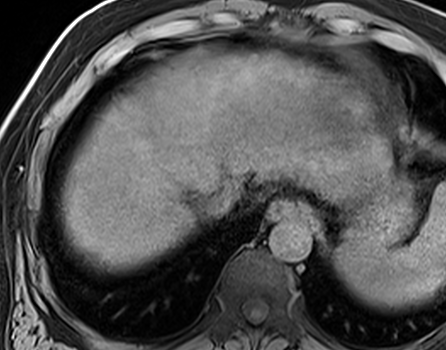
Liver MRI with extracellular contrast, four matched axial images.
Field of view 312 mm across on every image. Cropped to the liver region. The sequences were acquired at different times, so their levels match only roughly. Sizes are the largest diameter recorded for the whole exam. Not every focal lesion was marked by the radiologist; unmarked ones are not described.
(1/4) Pre-contrast T1 with fat suppression. A 1.5 cm observation in segment VIII is slightly brighter than the liver on pre-contrast T1.
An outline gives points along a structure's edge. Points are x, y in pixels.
The outline of the observation runs through 139,140 145,140 147,142 149,146 147,151 140,153 135,149 135,144.
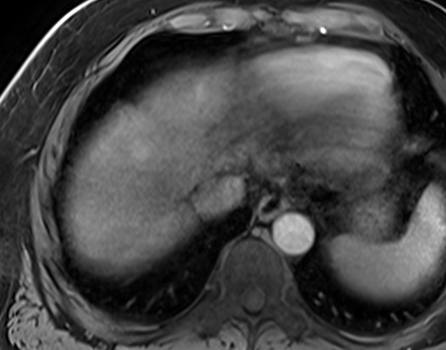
(2/4) Fat-suppressed T1, arterial phase. The observation shows arterial phase hyperenhancement. Outline of the observation: 136,143 141,143 147,148 149,154 146,158 138,159 135,157 133,147.
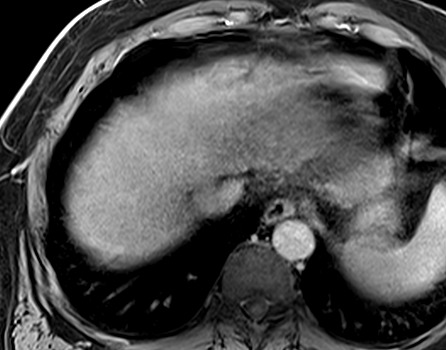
(3/4) Portal venous phase T1 with fat suppression. The observation is not visible in the portal venous phase.
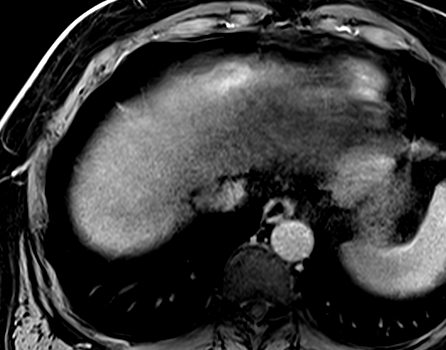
(4/4) Delayed phase T1 with fat suppression. The observation has no correlate in the delayed phase.
Impression: 1.5 cm observation in segment VIII. Major LI-RADS features recorded: arterial phase hyperenhancement. LR-3 (intermediate probability of malignancy). Recorded as a presumed dysplastic nodule; not diagnosed as HCC.